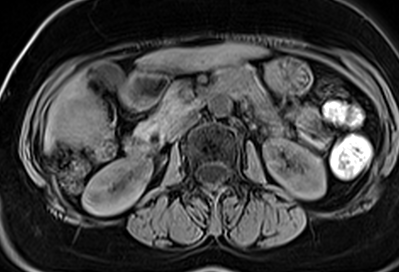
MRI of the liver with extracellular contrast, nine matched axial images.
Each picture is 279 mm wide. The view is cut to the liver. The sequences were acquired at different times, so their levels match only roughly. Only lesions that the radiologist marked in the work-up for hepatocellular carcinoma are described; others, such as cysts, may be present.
Image 1: Pre-contrast T1 with fat suppression. An observation of 47 mm in segment 5 has low signal on pre-contrast T1.
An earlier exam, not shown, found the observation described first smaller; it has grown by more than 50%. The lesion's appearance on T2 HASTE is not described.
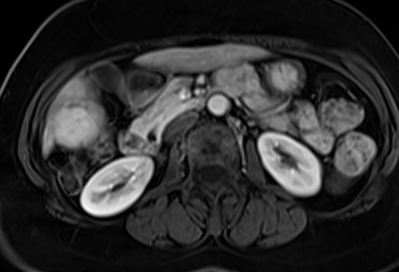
Image 2: T1 fat-sat after contrast, arterial phase. The observation is hyperenhancing in the arterial phase.
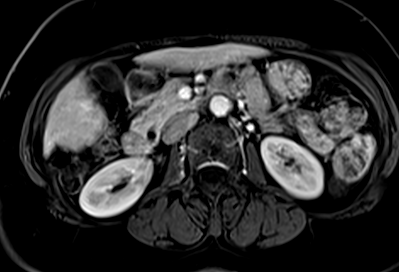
Image 3: T1 fat-sat after contrast, portal venous phase. The observation is about isointense to the liver in the portal venous phase.
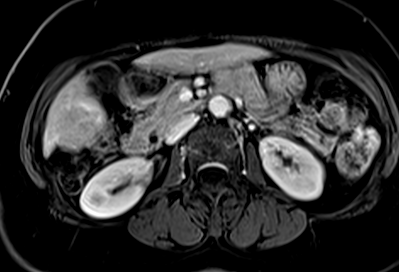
Image 4: Fat-suppressed T1, delayed phase. The observation is about isointense to the liver in the delayed phase and has an enhancing capsule.
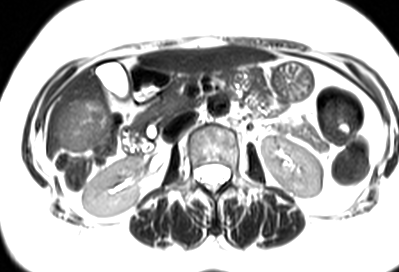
Image 5: T2 HASTE.
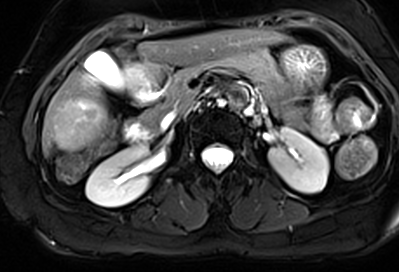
Image 6: T2 fat-sat. The observation is slightly brighter than the liver on T2.
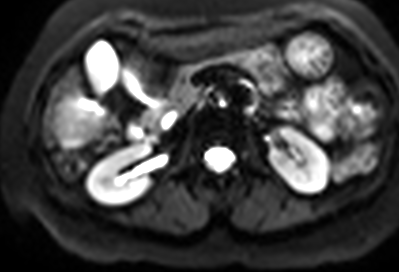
Image 7: Diffusion-weighted, low b-value (b = 40 s/mm²).
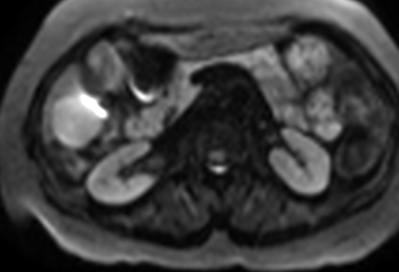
Image 8: Diffusion-weighted, high b-value, b800. The observation is markedly hyperintense on high b-value diffusion.
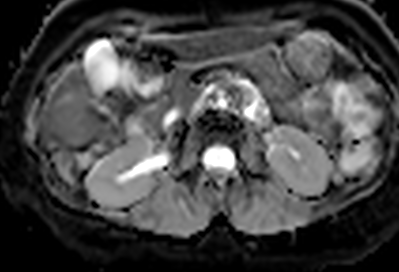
Image 9: Apparent diffusion coefficient map. The observation can be seen on the ADC map.
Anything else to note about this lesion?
The radiologist also recorded washout, which is at most subtle on these images.
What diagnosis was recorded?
47 mm observation in segment 5. Major features: arterial phase hyperenhancement, washout, an enhancing capsule and threshold growth. Further features on the exam: mosaic architecture. LI-RADS category LR-5 (definitely HCC). Biopsy showed well differentiated hepatocellular carcinoma.